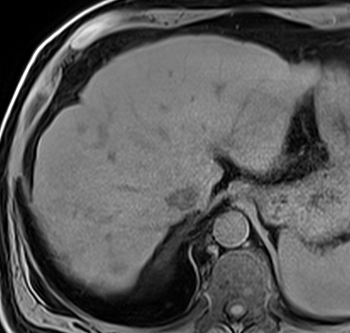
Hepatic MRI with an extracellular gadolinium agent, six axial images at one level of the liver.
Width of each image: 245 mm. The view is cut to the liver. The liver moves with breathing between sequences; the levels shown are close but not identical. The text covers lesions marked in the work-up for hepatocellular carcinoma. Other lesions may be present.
1. Unenhanced T1 fat-sat. A 15 mm observation in segment 7 is darker than the liver on pre-contrast T1.
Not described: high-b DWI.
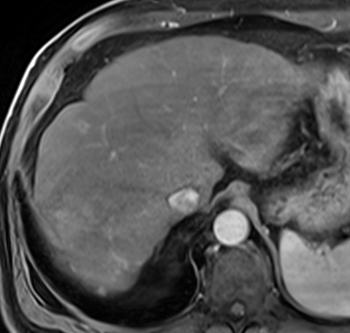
2. Arterial phase T1 with fat suppression. The observation in segment 7 is brighter than the liver in the arterial phase.
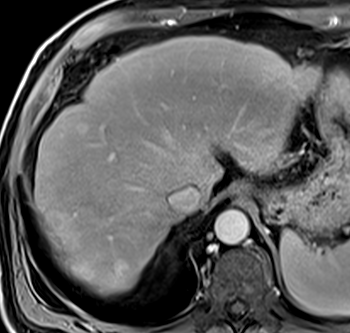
3. Portal venous phase T1 with fat suppression. The observation in segment 7 stays brighter than the liver in the portal venous phase (no washout) and has no enhancing capsule.
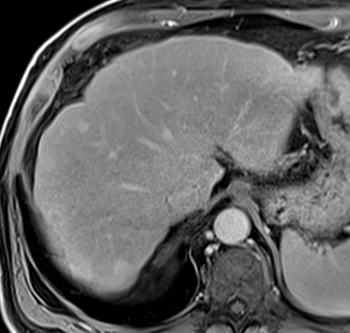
4. T1 fat-sat after contrast, delayed phase. The observation in segment 7 remains hyperintense to the liver in the delayed phase without washout.
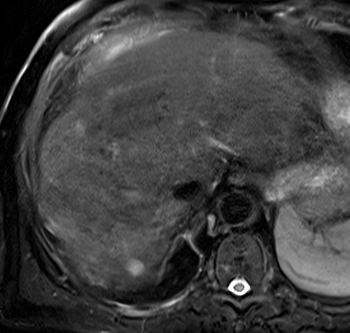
5. T2 with fat suppression. The observation in segment 7 is brighter than the liver on T2.
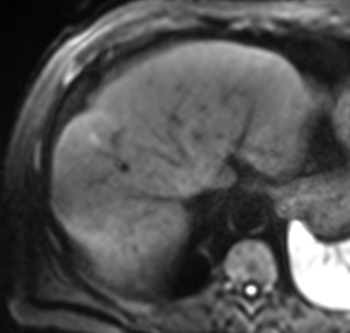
6. Diffusion-weighted, high b-value (b = 600).
Summary: 15 mm observation in segment 7. LI-RADS category LR-2 (probably benign). Final label: hemangioma. Also in view: a 12 mm observation in segment 8 (LR-2, hemangioma).